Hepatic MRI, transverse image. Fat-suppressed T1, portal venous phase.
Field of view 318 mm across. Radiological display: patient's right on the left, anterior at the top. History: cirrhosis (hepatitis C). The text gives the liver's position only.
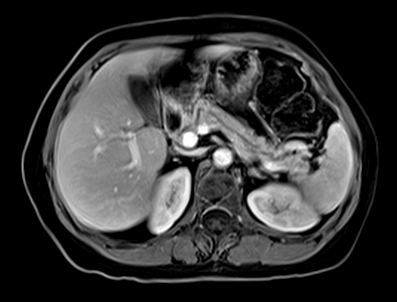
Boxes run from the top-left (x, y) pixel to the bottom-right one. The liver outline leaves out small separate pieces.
Bounding box of the liver: (59, 49) to (181, 229). Another part of it: (199, 46) to (236, 58).